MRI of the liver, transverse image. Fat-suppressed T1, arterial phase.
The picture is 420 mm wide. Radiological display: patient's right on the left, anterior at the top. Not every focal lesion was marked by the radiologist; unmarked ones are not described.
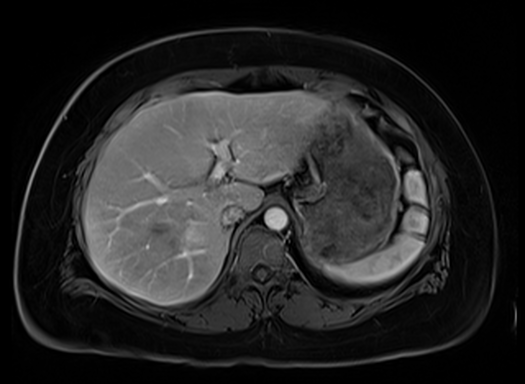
- Findings: This image shows a 21 mm observation in segment VII. It enhances more than the liver in the arterial phase. It is cut away from its widest part here.
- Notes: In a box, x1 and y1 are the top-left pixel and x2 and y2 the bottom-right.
- Position: Position of the observation: x1=185 y1=228 x2=199 y2=240.
- Impression: With all sequences, the radiologist's category is LI-RADS LR-5. Biopsy showed well differentiated hepatocellular carcinoma.